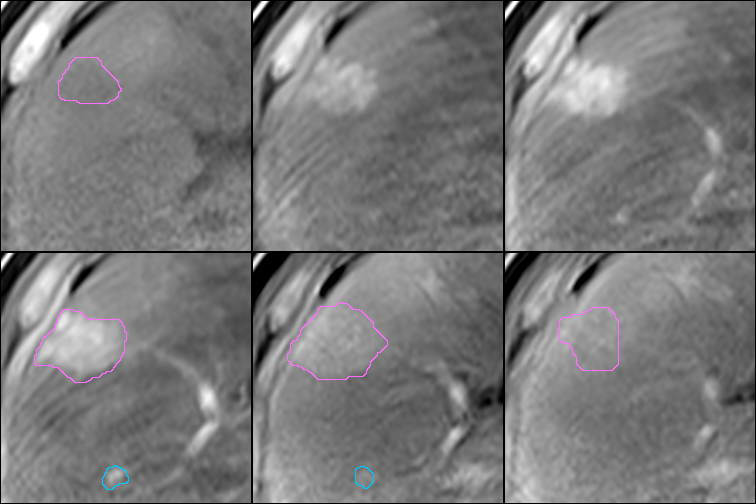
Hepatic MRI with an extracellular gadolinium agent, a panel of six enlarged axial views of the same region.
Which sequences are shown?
Top row, left to right: pre-contrast T1; first of three arterial acquisitions; arterial phase, second of three in one breath-hold. Bottom row: third of three arterial acquisitions; portal venous phase; delayed phase.
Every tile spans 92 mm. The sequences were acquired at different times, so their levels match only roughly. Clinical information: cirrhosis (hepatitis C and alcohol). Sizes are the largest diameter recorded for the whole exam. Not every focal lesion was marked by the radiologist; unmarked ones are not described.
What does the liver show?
There is a 35 mm lesion in segment VIII. It has nearly the same signal as the liver on pre-contrast T1. It shows arterial phase hyperenhancement. It is brighter than the liver in the portal venous phase and shows no capsule. It is brighter than the liver in the delayed phase. Washout was recorded for this lesion but is not obvious on these views.
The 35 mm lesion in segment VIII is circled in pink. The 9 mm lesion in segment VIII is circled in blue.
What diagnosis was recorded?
35 mm segment VIII lesion. Also recorded: fat in the lesion. LR-5 (definitely HCC). Biopsy: well differentiated hepatocellular carcinoma. Also in view: a lesion of 9 mm in segment VIII (LR-4, presumed dysplastic nodule).